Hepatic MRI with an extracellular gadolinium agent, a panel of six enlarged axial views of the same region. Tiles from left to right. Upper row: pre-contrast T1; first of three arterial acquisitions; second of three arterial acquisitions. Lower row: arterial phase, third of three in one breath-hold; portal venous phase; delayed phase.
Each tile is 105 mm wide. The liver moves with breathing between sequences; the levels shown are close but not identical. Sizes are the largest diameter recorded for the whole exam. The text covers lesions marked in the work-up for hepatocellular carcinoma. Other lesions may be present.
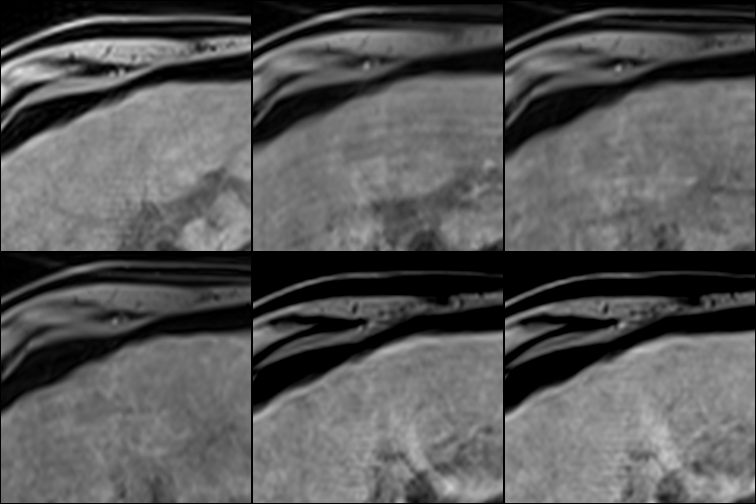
- Impression: This patient had no HCC. The liver is cirrhotic.